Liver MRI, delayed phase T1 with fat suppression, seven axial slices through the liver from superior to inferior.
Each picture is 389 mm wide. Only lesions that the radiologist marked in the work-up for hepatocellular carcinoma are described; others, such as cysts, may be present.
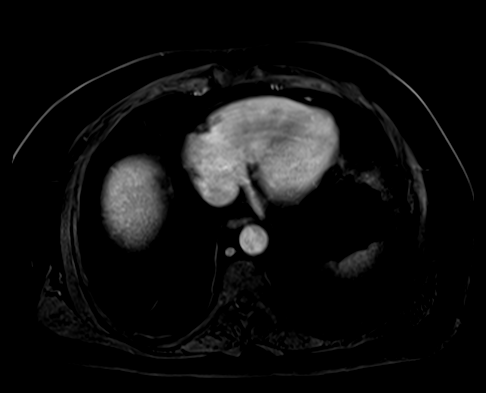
(1/7)
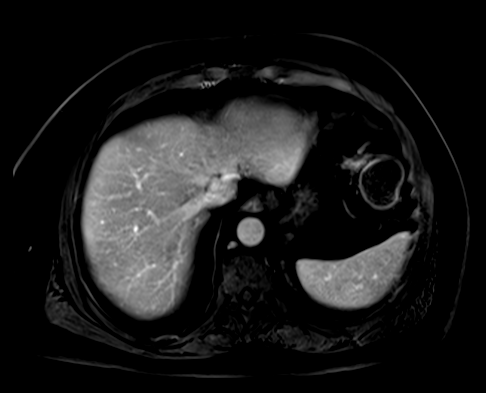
(2/7)
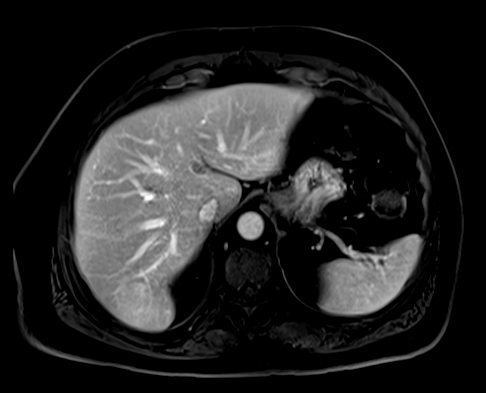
(3/7) A 14 mm nodule in segment I is about isointense to the liver in the delayed phase.
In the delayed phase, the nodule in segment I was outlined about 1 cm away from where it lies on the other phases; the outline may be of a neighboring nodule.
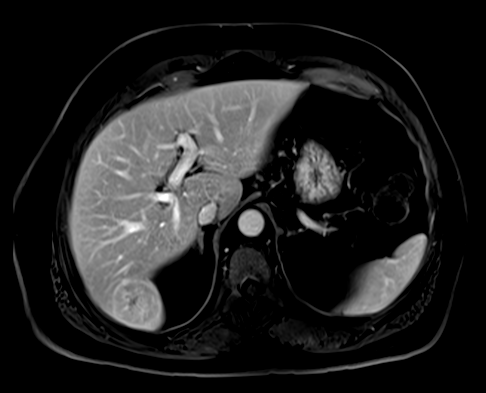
(4/7) A mass of 50 mm in segments VI and VII shows no washout in the delayed phase and is bordered by an enhancing capsule.
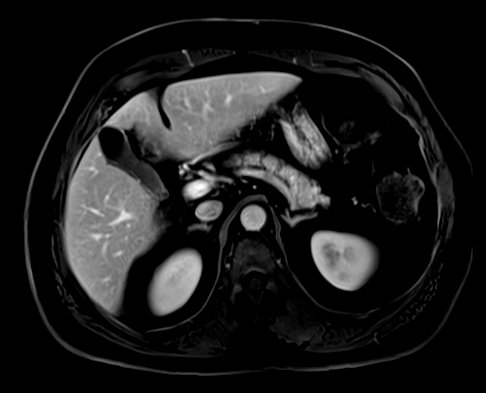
(5/7)
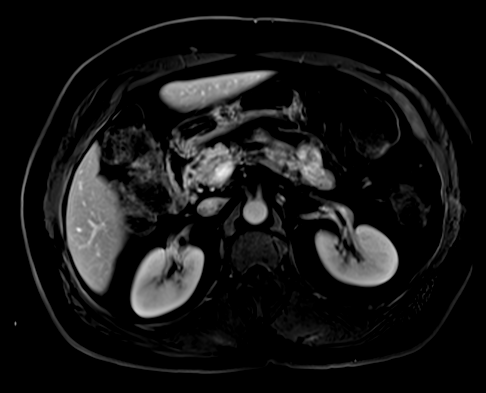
(6/7)
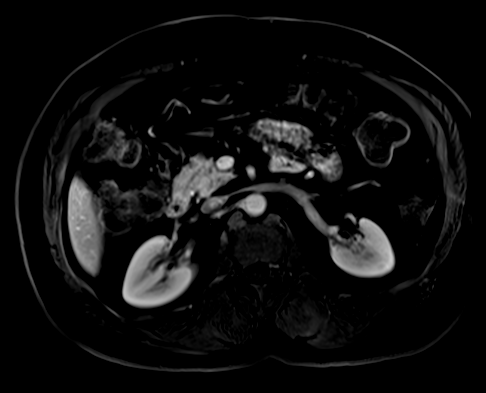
(7/7)
- Impression: Two lesions marked on this exam: 50 mm mass in segments VI and VII, LR-5, HCC by imaging; nodule of 14 mm in segment I, LR-5, HCC by imaging. Single tumor with satellite nodules, beyond early stage by the Barcelona criteria. Known cirrhosis. Background liver as recorded for the exam: mild cirrhotic distortion.